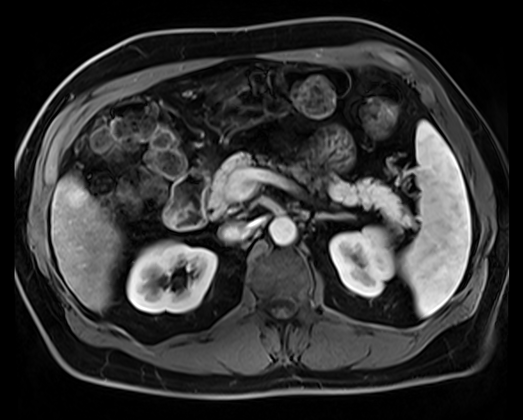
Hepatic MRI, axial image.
Fat-suppressed T1, arterial phase.
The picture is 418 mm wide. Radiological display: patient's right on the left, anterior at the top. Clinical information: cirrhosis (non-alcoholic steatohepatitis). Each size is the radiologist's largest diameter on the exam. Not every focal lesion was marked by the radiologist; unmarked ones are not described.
An observation of 18 mm in segment V is seen. It is hyperenhancing in the arterial phase.
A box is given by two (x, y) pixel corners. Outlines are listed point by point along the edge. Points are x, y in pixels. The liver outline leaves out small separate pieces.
Position of the observation: (67, 188)-(87, 209). On the whole exam it was read as LI-RADS category LR-4 (probably HCC). The radiologist's working diagnosis was a dysplastic nodule.
The outline of the liver runs through (70, 175) (71, 178) (86, 191) (88, 199) (92, 204) (92, 211) (94, 215) (113, 237) (113, 249) (103, 267) (100, 277) (101, 286) (106, 293) (106, 299) (101, 307) (94, 306) (80, 294) (72, 284) (64, 268) (61, 253) (55, 238) (57, 192) (63, 180).